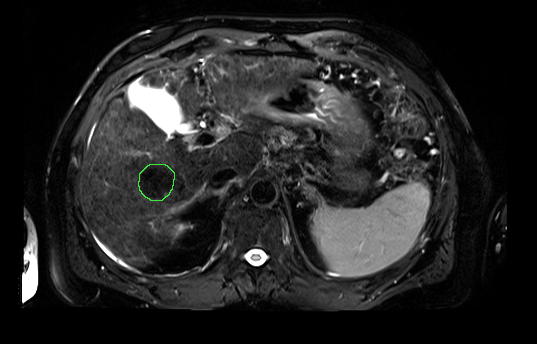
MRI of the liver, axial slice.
T2 with fat suppression.
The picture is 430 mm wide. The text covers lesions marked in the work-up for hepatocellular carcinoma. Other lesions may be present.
A 34 mm lesion in segment 5 is seen. It is darker than the liver on T2.
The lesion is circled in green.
On the whole exam it was read as LR-5 (definitely HCC). Biopsy: well differentiated hepatocellular carcinoma.